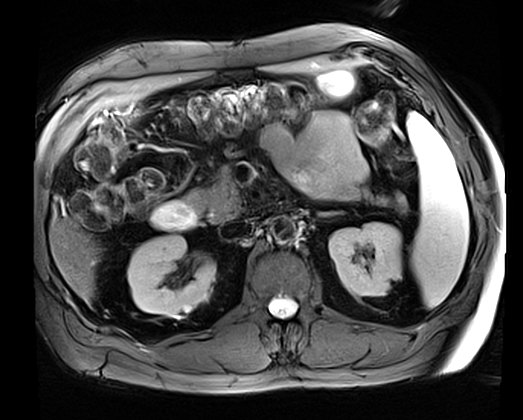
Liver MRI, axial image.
T2 with fat suppression.
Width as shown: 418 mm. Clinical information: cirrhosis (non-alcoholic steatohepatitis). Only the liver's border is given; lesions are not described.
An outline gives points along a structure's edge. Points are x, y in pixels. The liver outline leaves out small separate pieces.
Liver outline: (66, 218) (75, 221) (88, 229) (100, 243) (100, 255) (95, 264) (95, 301) (88, 295) (82, 293) (70, 281) (58, 259) (52, 235) (57, 221) (64, 220).